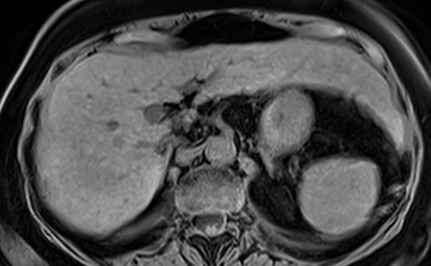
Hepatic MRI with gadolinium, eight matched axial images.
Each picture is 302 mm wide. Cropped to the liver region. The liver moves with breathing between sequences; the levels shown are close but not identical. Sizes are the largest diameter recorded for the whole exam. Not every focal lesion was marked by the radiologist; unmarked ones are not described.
Image 1 of 8: Fat-suppressed T1 before contrast. A 16 mm nodule in segment VIII is hypointense on pre-contrast T1.
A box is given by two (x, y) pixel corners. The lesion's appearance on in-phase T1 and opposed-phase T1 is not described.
The nodule lies within (113, 137)-(124, 147).
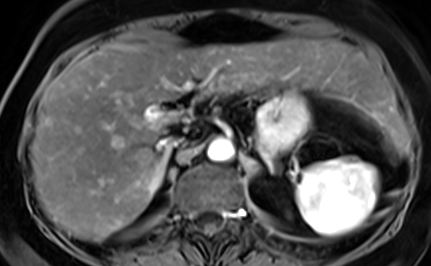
Image 2 of 8: T1 fat-sat after contrast, arterial phase. The nodule is hyperenhancing in the arterial phase. The nodule lies within (111, 135)-(124, 146).
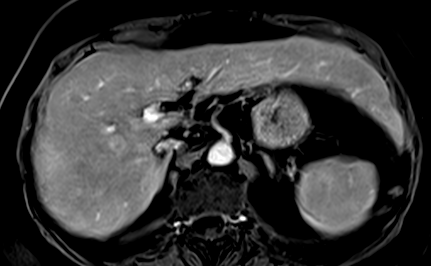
Image 3 of 8: T1 fat-sat after contrast, portal venous phase. The nodule shows no washout in the portal venous phase. Bounding box of the nodule: (109, 135)-(125, 152).
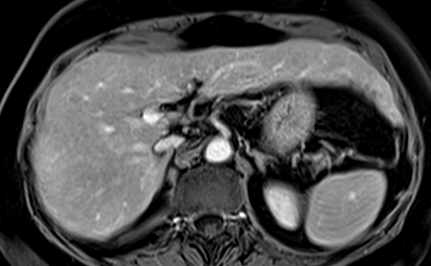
Image 4 of 8: Delayed phase T1 with fat suppression. The nodule shows no washout in the delayed phase and has an enhancing capsule. The nodule lies within (109, 137)-(124, 151).
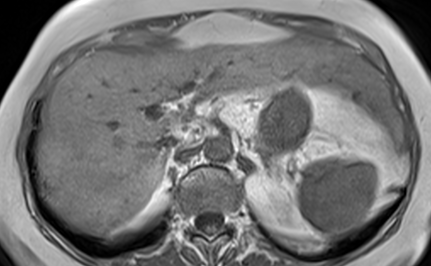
Image 5 of 8: T1 in-phase.
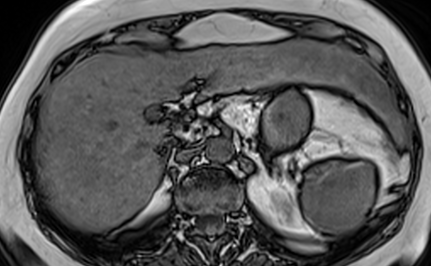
Image 6 of 8: Opposed-phase T1.
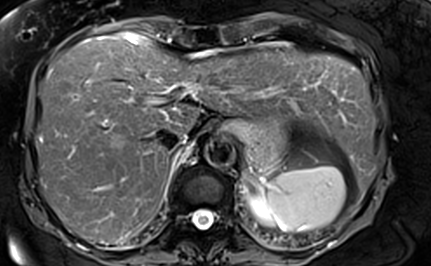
Image 7 of 8: T2 with fat suppression. The nodule has high signal on T2. Bounding box of the nodule: (111, 134)-(124, 148).
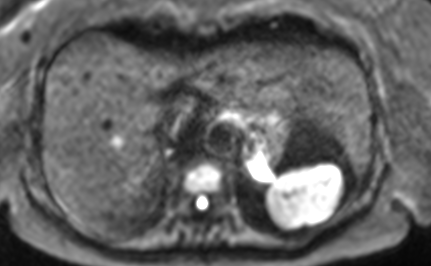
Image 8 of 8: Diffusion-weighted, high b-value, b800. The nodule is hyperintense on high b-value diffusion. Position of the nodule: (112, 136)-(123, 147).
Major LI-RADS features recorded: arterial phase hyperenhancement and an enhancing capsule. Recorded as hepatocellular carcinoma.